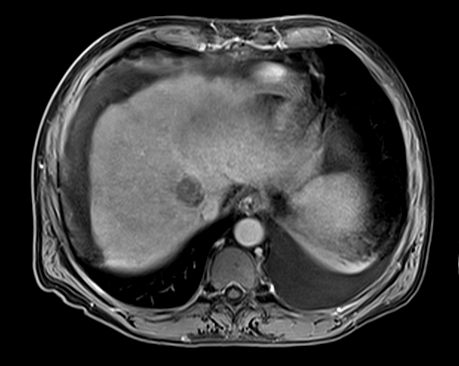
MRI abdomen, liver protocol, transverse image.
Fat-suppressed T1, portal venous phase.
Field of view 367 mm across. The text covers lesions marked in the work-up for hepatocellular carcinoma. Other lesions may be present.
- Findings: There is a 28 mm lesion in segment VIII. It is darker than the liver in the portal venous phase. An enhancing capsule in the portal venous phase was recorded for this lesion.
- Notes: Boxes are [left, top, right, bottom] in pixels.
- Position: Bounding box of the lesion: [178, 176, 203, 206]. Box from a second reader's outline: [175, 173, 203, 209].
- Impression: With all sequences, the radiologist's category is LR-5 (definitely HCC). Biopsy showed hepatocellular carcinoma.